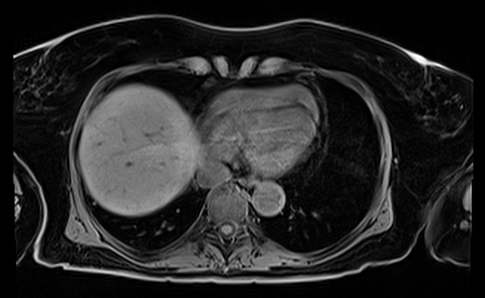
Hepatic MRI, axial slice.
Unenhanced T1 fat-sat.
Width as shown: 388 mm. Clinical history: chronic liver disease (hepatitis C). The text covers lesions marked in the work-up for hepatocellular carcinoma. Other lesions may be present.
{"impression": "No hepatocellular carcinoma was diagnosed in this patient."}